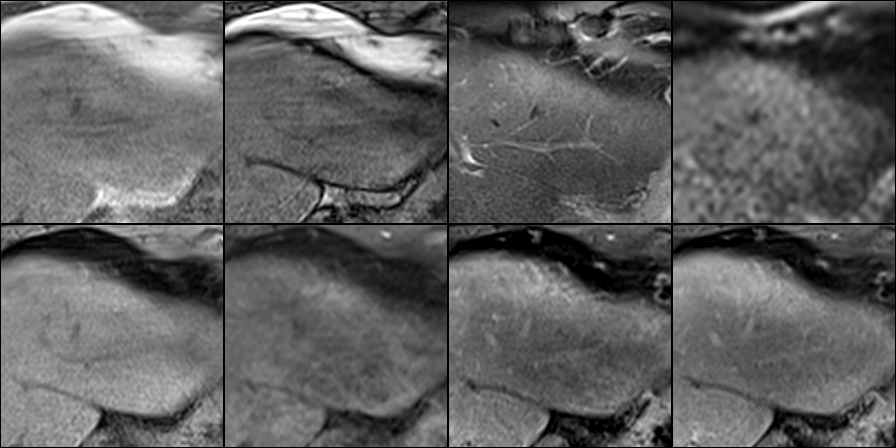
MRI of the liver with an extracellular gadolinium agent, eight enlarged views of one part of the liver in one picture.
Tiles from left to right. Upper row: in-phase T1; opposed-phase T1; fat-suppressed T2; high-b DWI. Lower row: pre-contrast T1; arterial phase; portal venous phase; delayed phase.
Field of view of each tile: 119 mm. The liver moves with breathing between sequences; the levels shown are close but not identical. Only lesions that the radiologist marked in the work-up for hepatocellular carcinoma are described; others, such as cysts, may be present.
Summary: This patient had no HCC. The liver is cirrhotic.